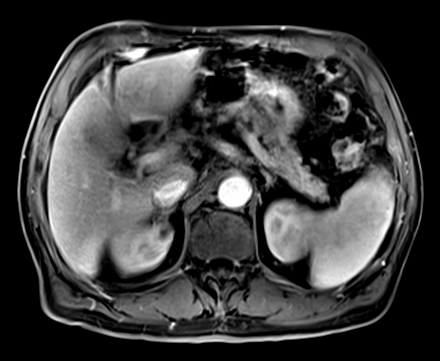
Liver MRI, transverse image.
Portal venous phase T1 with fat suppression.
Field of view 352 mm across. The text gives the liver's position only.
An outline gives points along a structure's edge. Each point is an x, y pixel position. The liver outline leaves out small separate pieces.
Liver outline: 215,43 214,56 209,62 205,81 189,107 175,119 166,123 150,123 145,118 144,107 135,101 137,112 131,111 129,115 137,124 123,142 117,156 120,163 141,160 178,130 184,130 187,132 187,144 197,161 197,174 188,176 182,163 163,169 148,184 149,193 160,201 160,205 140,237 119,252 101,273 84,267 59,236 50,200 49,163 53,135 66,108 102,68 107,89 116,98 119,107 131,109 132,100 123,89 123,74 130,59 175,53.